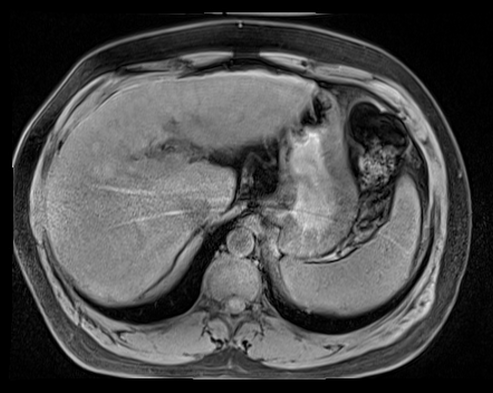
Hepatic MRI, transverse image.
Fat-suppressed T1 before contrast.
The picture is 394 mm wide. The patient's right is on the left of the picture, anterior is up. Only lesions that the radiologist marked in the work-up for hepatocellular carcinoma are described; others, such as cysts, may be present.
Reading: There is a nodule in segment VIII. It is about isointense to the liver on pre-contrast T1. Segment V nodule. It is about isointense to the liver on pre-contrast T1. This image shows an 11 mm nodule in segment VI. It has nearly the same signal as the liver on pre-contrast T1.
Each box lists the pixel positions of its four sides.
The nodule in segment VIII lies within left=82, top=167, right=111, bottom=191. The nodule in segment V lies within left=87, top=144, right=97, bottom=156. Bounding box of the nodule in segment VI: left=133, top=222, right=144, bottom=232.
Summary: Whole exam. The nodule in segment VIII: LR-5, HCC by imaging. The nodule in segment V: LR-3, presumed dysplastic nodule. The nodule in segment VI: LR-3, presumed dysplastic nodule.